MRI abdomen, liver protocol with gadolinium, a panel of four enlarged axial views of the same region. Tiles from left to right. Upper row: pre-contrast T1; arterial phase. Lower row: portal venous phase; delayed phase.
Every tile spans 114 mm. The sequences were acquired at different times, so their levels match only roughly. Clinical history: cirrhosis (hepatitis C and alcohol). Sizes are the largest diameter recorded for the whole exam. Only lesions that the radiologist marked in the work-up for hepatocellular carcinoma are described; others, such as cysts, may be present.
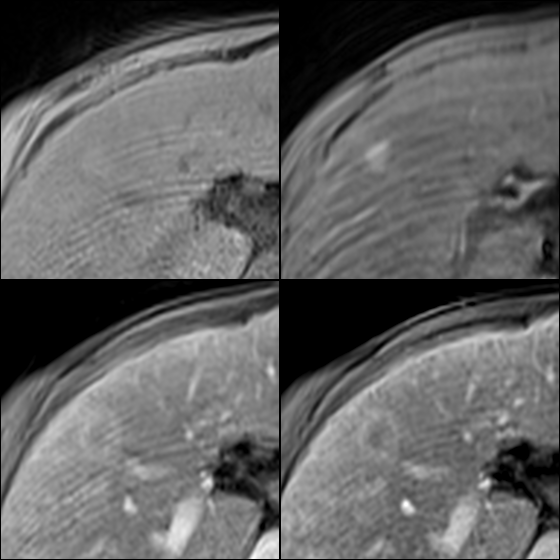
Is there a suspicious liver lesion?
There is a 2.2 cm segment V lesion. It enhances more than the liver in the arterial phase. It has nearly the same signal as the liver in the portal venous phase and has an enhancing capsule. It shows subtle washout in the delayed phase. It cannot be told from the liver on pre-contrast T1.
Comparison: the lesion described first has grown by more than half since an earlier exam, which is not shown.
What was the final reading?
2.2 cm lesion in segment V. Major LI-RADS features recorded: arterial phase hyperenhancement, washout, an enhancing capsule and threshold growth. LR-5 (definitely HCC). Biopsy showed poorly differentiated hepatocellular carcinoma.